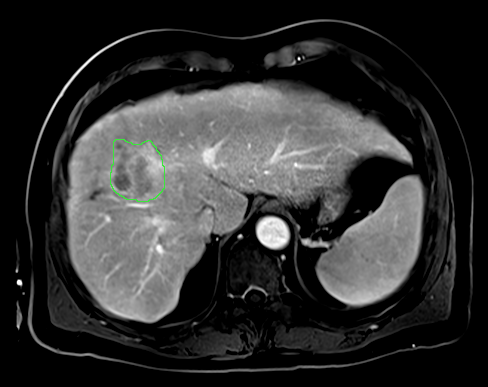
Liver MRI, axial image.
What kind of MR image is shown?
Fat-suppressed T1, delayed phase.
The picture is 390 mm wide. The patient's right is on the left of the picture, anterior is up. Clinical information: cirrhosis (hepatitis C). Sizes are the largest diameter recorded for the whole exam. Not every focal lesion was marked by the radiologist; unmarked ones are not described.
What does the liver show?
A 70 mm mass in segment 8 is seen. It is darker than the liver in the delayed phase (washout) and is bordered by an enhancing capsule.
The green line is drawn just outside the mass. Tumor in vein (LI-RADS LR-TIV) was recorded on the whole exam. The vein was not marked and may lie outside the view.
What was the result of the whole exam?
Recorded diagnosis: HCC.